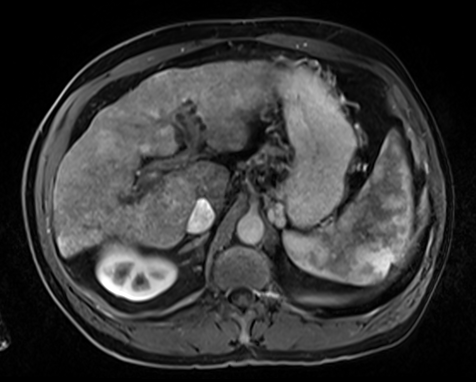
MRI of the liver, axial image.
Arterial phase T1 with fat suppression.
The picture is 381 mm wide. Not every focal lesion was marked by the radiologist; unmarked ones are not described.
Findings: There is a 28 mm segment 8 lesion. It is brighter than the liver in the arterial phase.
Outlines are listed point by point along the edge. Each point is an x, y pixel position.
Outline of the lesion: 105,130 117,133 124,143 124,152 116,158 104,157 98,150 98,134.
Summary: On the whole exam it was read as LI-RADS category LR-5 (definitely HCC). Diagnosed as hepatocellular carcinoma on imaging.